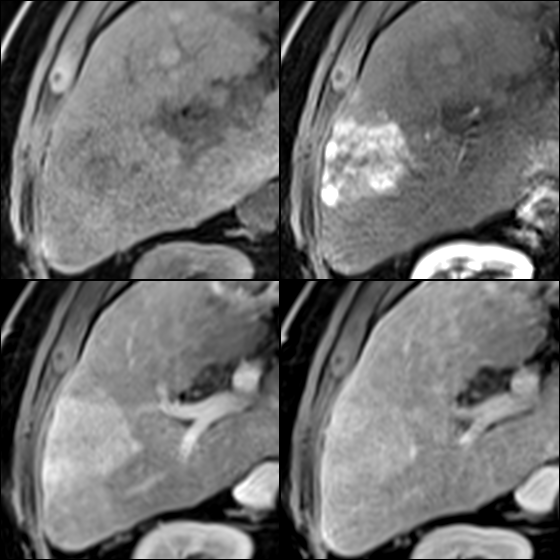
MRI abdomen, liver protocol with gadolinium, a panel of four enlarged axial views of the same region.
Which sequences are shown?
Top row, left to right: pre-contrast T1; arterial phase. Bottom row: portal venous phase; delayed phase.
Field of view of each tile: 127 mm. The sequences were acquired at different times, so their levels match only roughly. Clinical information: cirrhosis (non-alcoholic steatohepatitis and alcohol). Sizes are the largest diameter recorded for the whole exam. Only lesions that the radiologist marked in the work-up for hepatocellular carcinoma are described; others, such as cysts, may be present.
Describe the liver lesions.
This image shows a 63 mm mass in segments 5, 6, 7 and 8. It is hyperenhancing in the arterial phase. It remains hyperintense to the liver in the portal venous phase without washout and has no enhancing capsule. It remains hyperintense to the liver in the delayed phase without washout. It is not visible on pre-contrast T1.
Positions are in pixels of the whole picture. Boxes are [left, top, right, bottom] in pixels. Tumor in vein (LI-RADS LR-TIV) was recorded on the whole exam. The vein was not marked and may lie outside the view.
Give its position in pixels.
Position of the mass on the portal venous phase tile: [43, 395, 139, 490]. On the arterial phase tile, the mass lies within [322, 109, 410, 206].
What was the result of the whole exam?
63 mm mass in segments 5, 6, 7 and 8. Further features on the exam: mosaic architecture. Biopsy: hepatocellular carcinoma.